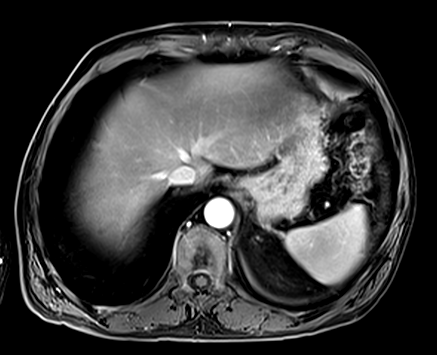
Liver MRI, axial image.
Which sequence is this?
T1 fat-sat after contrast, portal venous phase.
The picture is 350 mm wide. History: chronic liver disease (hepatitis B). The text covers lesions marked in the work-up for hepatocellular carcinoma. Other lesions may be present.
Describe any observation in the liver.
This patient had no HCC.